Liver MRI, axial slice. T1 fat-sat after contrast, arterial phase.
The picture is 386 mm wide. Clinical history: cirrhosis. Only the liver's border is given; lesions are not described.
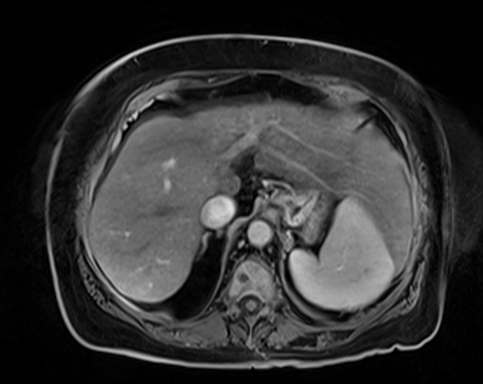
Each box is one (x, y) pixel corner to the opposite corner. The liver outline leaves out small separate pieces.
The liver lies within (93, 107) to (411, 297).